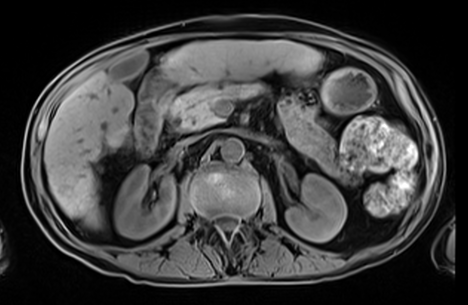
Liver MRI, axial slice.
Fat-suppressed T1 before contrast.
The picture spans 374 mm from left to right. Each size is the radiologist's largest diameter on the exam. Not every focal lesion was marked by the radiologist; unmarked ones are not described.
Findings: There is a 12 mm segment 3 nodule. It is about isointense to the liver on pre-contrast T1.
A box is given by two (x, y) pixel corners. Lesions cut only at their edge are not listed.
Position of the nodule: (162, 59)-(171, 65).